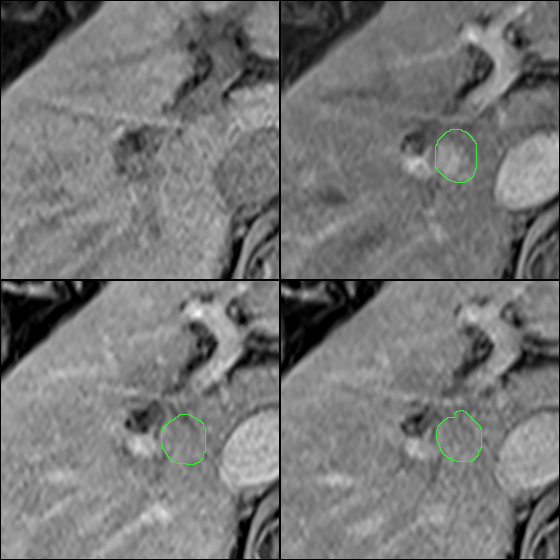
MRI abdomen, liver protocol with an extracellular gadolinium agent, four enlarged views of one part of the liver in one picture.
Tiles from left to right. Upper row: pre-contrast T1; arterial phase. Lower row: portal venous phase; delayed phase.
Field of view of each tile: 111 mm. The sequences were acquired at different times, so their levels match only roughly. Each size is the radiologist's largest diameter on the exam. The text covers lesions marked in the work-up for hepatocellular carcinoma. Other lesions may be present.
Reading: This image shows a lesion of 21 mm in segment 6. It shows arterial phase hyperenhancement. It is partly darker than the liver in the portal venous phase (subtle washout). It is partly darker than the liver in the delayed phase (subtle washout) and is bordered by an enhancing capsule. It has no correlate on pre-contrast T1.
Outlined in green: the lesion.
Summary: 21 mm segment 6 lesion. LR-5 (definitely HCC). Biopsy showed well differentiated hepatocellular carcinoma.